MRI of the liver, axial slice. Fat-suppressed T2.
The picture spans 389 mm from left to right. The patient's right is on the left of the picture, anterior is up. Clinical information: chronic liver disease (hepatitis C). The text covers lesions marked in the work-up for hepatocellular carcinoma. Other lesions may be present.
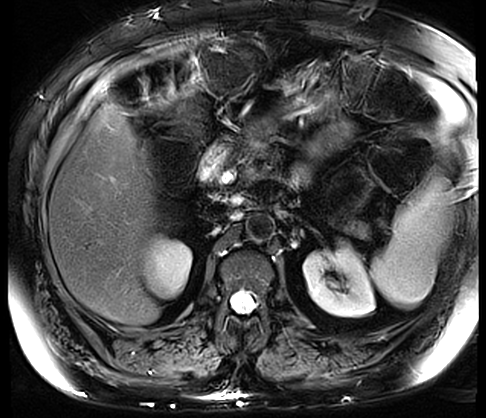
No HCC was found on this exam.
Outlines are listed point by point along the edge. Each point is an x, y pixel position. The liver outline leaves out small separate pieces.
The outline of the liver runs through 106,104 116,107 123,115 130,130 135,136 146,164 150,191 150,210 146,224 146,232 143,239 143,247 141,249 140,260 138,263 138,273 141,286 147,298 156,310 156,315 145,321 132,318 117,318 115,316 102,313 89,306 69,286 66,277 61,270 57,248 52,235 52,205 54,203 54,194 61,173 77,148 87,127.